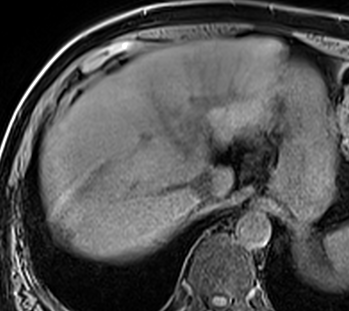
MRI of the liver with extracellular contrast, one level of the liver on seven sequences.
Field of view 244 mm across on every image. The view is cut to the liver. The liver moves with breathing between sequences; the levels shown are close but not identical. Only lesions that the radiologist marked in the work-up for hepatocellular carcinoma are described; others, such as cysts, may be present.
(1/7) Pre-contrast T1 with fat suppression. The 9 mm segment IV lesion has no correlate on pre-contrast T1.
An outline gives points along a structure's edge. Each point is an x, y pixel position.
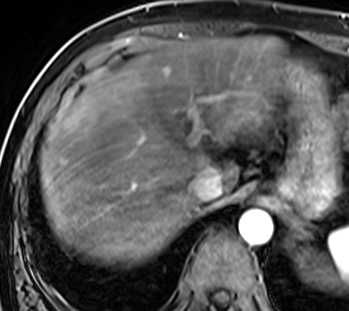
(2/7) T1 fat-sat after contrast, arterial phase. The lesion in segment IV enhances more than the liver in the arterial phase. The outline of the lesion in segment IV runs through (163, 67) (170, 68) (170, 74) (166, 77) (163, 73).
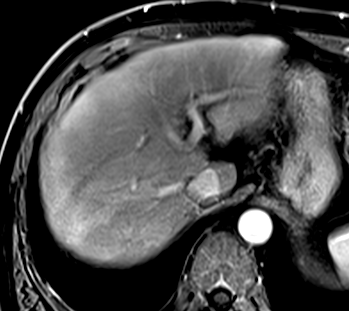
(3/7) T1 fat-sat after contrast, portal venous phase. The lesion in segment IV is about isointense to the liver in the portal venous phase and has no enhancing capsule. Outline of the lesion in segment IV: (166, 66) (171, 68) (171, 74) (164, 74) (162, 68).
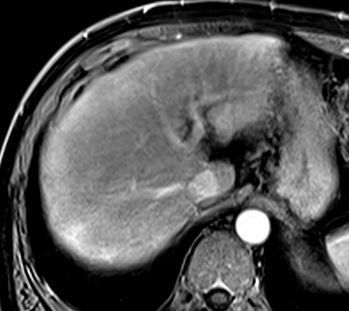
(4/7) Delayed phase T1 with fat suppression. The lesion in segment IV cannot be told from the liver in the delayed phase.
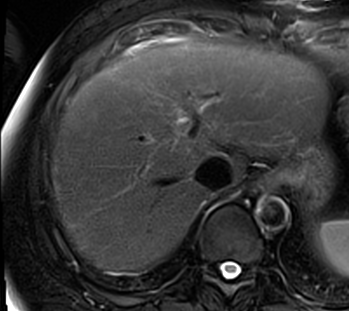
(5/7) Fat-suppressed T2. The lesion in segment IV cannot be told from the liver on T2.
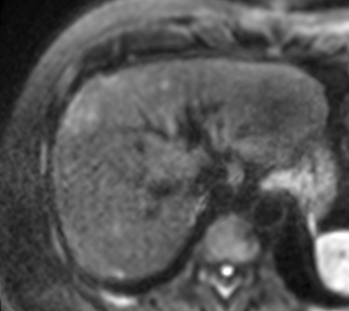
(6/7) DWI at high b-value (b = 800). The lesion in segment IV has high signal on high b-value diffusion. Outline of the lesion in segment IV: (164, 80) (168, 81) (165, 90) (161, 88) (161, 83).
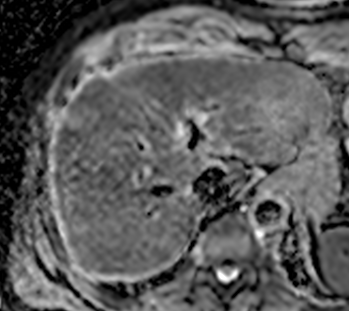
(7/7) Apparent diffusion coefficient map. The lesion in segment IV is not visible on the ADC map.
Washout in the portal venous phase was recorded for this lesion and is subtle at most on these images. LR-4 (probably HCC). Recorded as a presumed dysplastic nodule; not diagnosed as HCC. Also in view: a 3.5 cm segment VIII lesion (LR-5, biopsy-proven HCC).